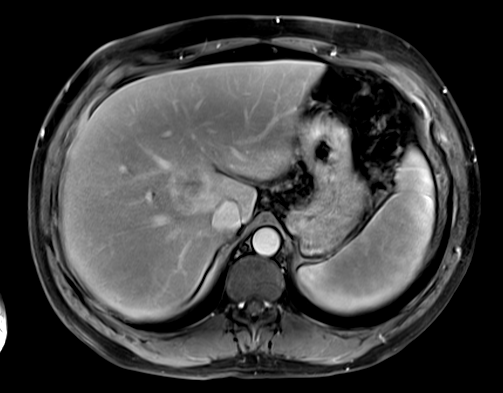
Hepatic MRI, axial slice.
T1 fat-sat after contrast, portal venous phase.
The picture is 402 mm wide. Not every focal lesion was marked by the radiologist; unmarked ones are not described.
A 70 mm observation in segment 1 is seen. It is about isointense to the liver in the portal venous phase. It is cut away from its widest part here. The radiologist also recorded an enhancing capsule in the portal venous phase. Washout in the portal venous phase was recorded for this lesion and is subtle at most on this image.
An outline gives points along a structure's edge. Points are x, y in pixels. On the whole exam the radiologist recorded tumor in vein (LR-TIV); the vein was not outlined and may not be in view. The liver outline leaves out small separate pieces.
Recorded diagnosis: HCC.
The liver's border passes through 271,61 316,62 320,63 322,68 296,103 286,141 287,162 280,172 275,176 253,179 240,172 235,174 213,160 208,161 223,178 232,180 254,191 254,202 249,219 247,221 242,220 237,204 233,200 224,198 214,207 208,219 208,226 228,235 214,247 204,271 190,292 168,313 156,317 136,317 113,309 97,299 93,292 78,280 66,262 64,252 64,200 68,168 92,118 113,97 146,78 206,69 222,64.